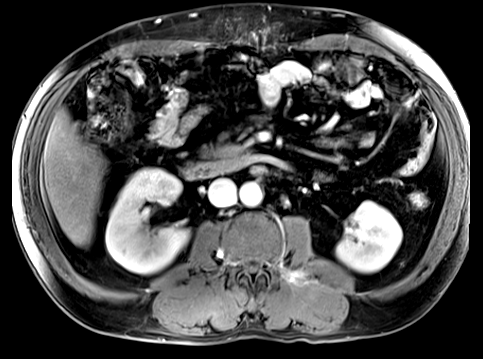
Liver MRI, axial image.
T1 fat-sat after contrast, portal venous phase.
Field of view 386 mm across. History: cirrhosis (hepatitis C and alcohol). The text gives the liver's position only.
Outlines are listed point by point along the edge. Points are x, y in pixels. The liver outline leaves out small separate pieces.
The liver's border passes through 62,112 82,147 100,164 99,186 92,212 92,228 89,240 86,244 72,237 66,230 58,215 55,213 47,183 47,153 49,138 54,124.